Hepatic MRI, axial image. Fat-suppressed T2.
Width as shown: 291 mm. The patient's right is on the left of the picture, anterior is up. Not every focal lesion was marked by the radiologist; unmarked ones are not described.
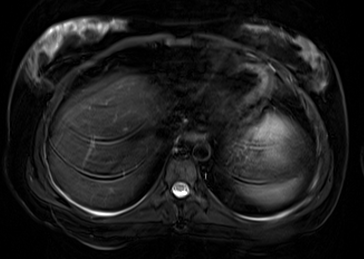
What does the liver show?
No hepatocellular carcinoma was diagnosed in this patient. No cirrhosis was recorded.